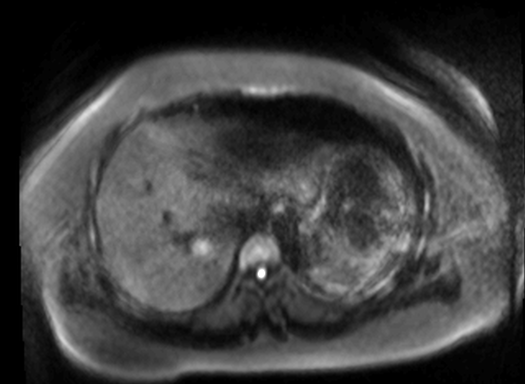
MRI abdomen, liver protocol, transverse image.
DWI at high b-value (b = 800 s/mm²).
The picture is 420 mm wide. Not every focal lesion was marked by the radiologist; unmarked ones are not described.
There is a 2.1 cm segment 7 lesion. It has high signal on high b-value diffusion. This slice passes off its center.
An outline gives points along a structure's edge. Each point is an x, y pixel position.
Outline of the lesion: (197, 241) (205, 241) (208, 244) (209, 249) (205, 253) (195, 252) (193, 245). With all sequences, the radiologist's category is LI-RADS category LR-5 (definitely HCC). Tissue diagnosis: well differentiated HCC.